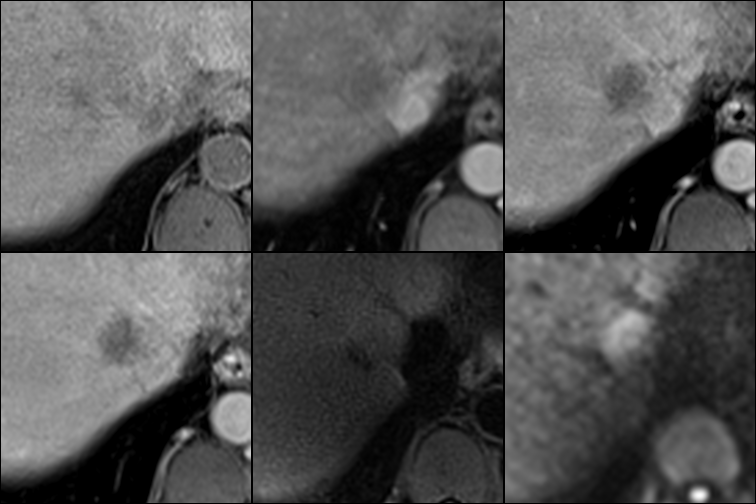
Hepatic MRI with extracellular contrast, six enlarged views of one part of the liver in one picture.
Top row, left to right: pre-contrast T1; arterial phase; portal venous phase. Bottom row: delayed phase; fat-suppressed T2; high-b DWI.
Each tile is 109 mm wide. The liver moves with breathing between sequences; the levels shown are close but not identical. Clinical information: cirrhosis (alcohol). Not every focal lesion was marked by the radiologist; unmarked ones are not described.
Description: There is a 28 mm segment VIII lesion. It is about isointense to the liver on pre-contrast T1. It is darker than the liver in the arterial phase. It is darker than the liver in the portal venous phase. It is darker than the liver in the delayed phase. It is slightly brighter than the liver on T2. It has high signal on high b-value diffusion. An enhancing capsule was recorded for this lesion. Arterial phase hyperenhancement was recorded for this lesion but is not obvious on these views. It is cut away from its widest part on these views.
IMPRESSION: 28 mm lesion in segment VIII. Major features: arterial phase hyperenhancement and an enhancing capsule. Also recorded: necrosis. LI-RADS LR-5. Biopsy showed hepatocellular carcinoma.